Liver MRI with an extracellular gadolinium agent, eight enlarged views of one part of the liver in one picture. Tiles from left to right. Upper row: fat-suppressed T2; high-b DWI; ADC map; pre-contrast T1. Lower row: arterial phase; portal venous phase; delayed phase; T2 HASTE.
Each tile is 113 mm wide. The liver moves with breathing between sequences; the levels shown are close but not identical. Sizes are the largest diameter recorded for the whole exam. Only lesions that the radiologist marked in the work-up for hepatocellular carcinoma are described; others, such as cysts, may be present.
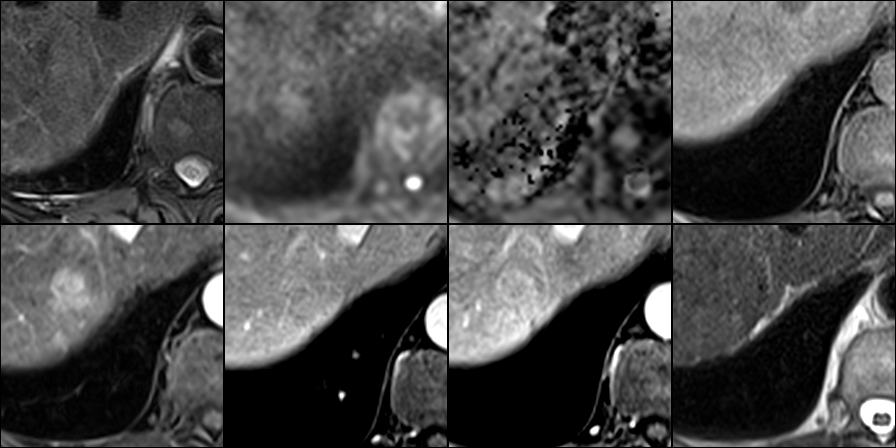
Reading: A lesion of 28 mm in segment VII is seen. It is mildly hyperintense on T2. It shows arterial phase hyperenhancement. It shows subtle washout in the portal venous phase and shows no capsule. It has nearly the same signal as the liver in the delayed phase. It has no correlate on high b-value diffusion, on the ADC map or on pre-contrast T1. There is no restricted diffusion.
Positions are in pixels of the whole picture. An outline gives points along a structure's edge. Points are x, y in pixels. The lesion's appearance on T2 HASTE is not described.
Outline of the lesion on the portal venous phase tile: 289,272 298,277 308,290 305,299 301,302 296,302 281,293. On the fat-suppressed T2 tile, the outline of the lesion runs through 57,50 79,52 84,57 94,84 91,95 69,92 59,85 54,75 54,56.
IMPRESSION: 28 mm segment VII lesion. LI-RADS category LR-5 (definitely HCC). Biopsy showed well differentiated hepatocellular carcinoma.